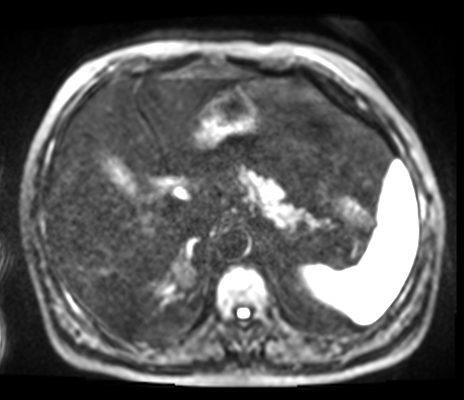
MRI of the liver, transverse image.
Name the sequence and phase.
Diffusion-weighted, high b-value, b800.
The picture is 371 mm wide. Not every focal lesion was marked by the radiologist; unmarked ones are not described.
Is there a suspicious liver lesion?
No hepatocellular carcinoma was diagnosed in this patient. Known cirrhosis.